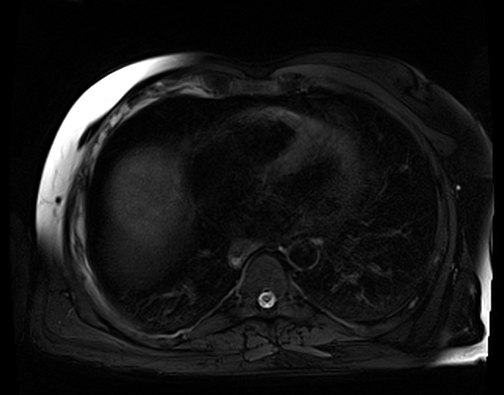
MRI of the liver, T2 fat-sat, series of seven axial images through the liver, cranial to caudal.
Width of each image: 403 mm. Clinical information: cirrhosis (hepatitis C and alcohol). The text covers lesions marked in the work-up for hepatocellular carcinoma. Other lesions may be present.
Image 1 of 7
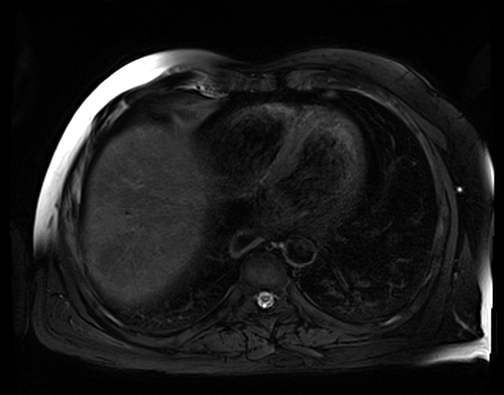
Image 2 of 7
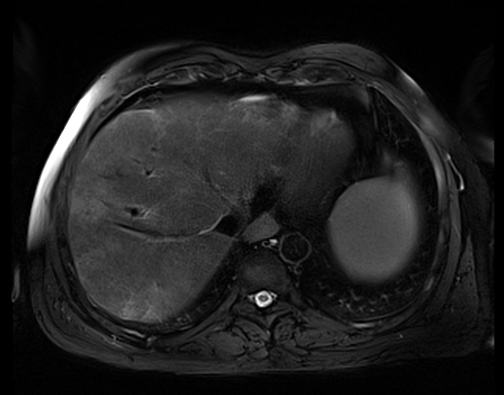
Image 3 of 7
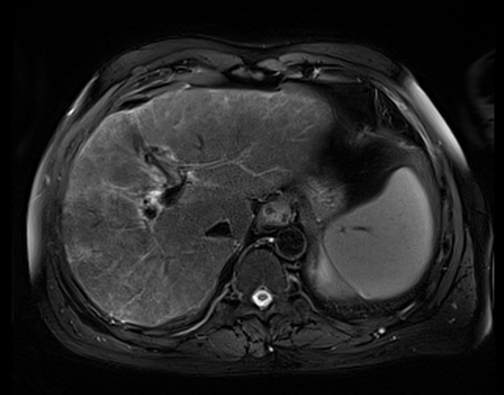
Image 4 of 7
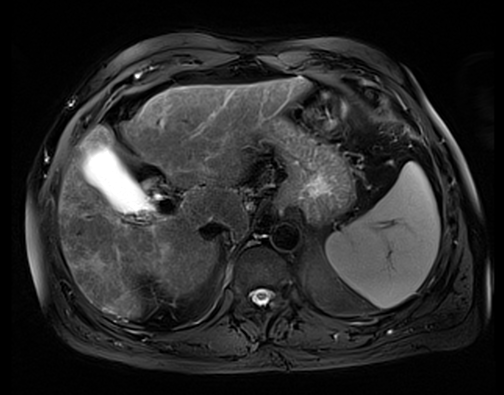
Image 5 of 7
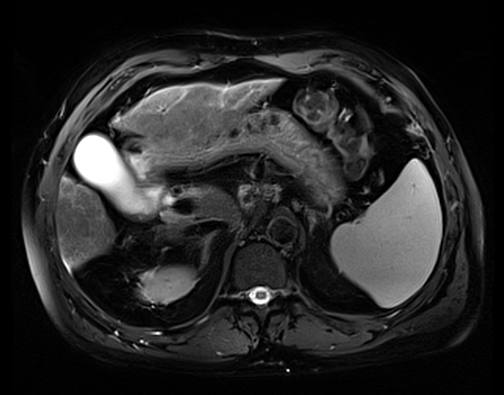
Image 6 of 7
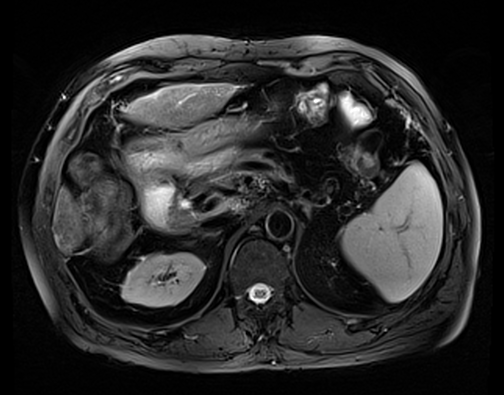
Image 7 of 7
No HCC was found on this exam.